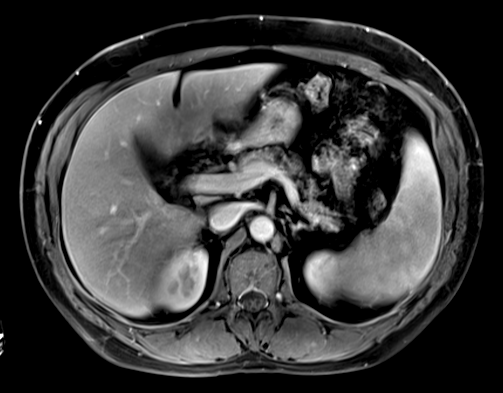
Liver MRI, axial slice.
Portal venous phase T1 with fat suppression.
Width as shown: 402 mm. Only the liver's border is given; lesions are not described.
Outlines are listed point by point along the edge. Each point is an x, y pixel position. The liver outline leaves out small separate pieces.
Liver outline: 175,74 175,80 168,92 168,104 161,109 159,122 151,129 137,128 130,134 131,157 138,177 146,186 159,196 165,206 187,213 193,213 198,218 202,218 202,222 194,235 192,245 180,248 172,253 159,269 152,290 152,303 149,311 142,314 133,314 124,312 105,302 79,274 77,266 71,258 64,240 63,210 65,203 65,186 73,156 85,131 98,111 114,97 134,86 148,82 152,79. Another part of it: 253,66 272,66 272,68 266,76 261,79 261,81 238,99 220,103 194,103 188,97 184,100 185,81 191,75 204,75 207,73 232,71 251,68.